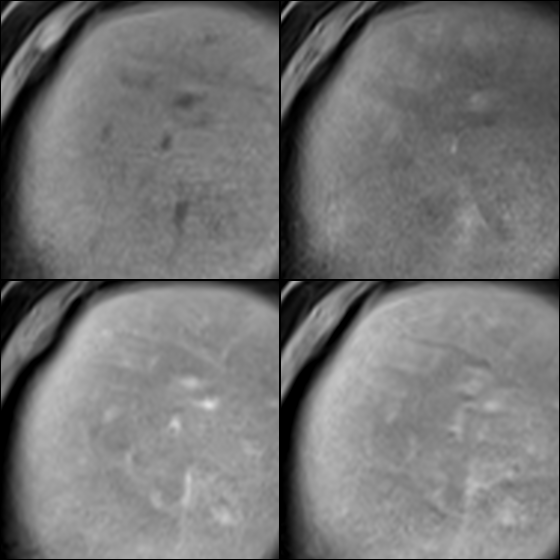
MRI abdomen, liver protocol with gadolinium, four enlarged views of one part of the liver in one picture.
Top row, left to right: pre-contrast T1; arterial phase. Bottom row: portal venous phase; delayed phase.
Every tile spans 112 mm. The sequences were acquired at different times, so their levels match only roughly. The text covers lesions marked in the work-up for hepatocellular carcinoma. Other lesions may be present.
- Impression: No HCC was found on this exam. No cirrhosis was recorded.